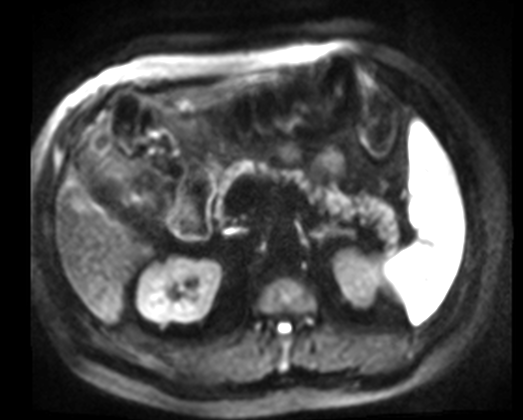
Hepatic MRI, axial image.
DWI at high b-value (b = 800).
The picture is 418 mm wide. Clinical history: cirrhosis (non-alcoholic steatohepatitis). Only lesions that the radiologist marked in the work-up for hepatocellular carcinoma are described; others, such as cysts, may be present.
Reading: Observation of 1.8 cm in segment 5. It is hyperintense on high b-value diffusion.
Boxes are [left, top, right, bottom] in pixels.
Bounding box of the observation: [70, 196, 84, 211].
Impression: On the whole exam it was read as LR-4 (probably HCC). The radiologist's working diagnosis was a dysplastic nodule.